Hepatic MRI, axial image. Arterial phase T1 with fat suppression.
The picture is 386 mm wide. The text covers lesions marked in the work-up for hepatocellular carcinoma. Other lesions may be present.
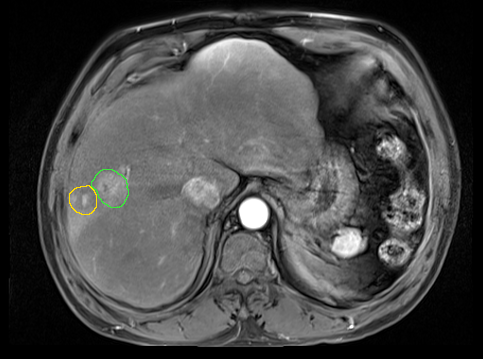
Description: A lesion of 2.1 cm in segment 8 is seen. It is hyperintense in the arterial phase. This image shows a 3.7 cm lesion in segment 8. It shows arterial phase hyperenhancement.
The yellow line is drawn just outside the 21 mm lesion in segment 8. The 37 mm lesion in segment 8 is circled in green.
Impression: Whole exam. The 21 mm lesion in segment 8: LR-5, HCC by imaging. The 37 mm lesion in segment 8: LR-5, biopsy-proven HCC.